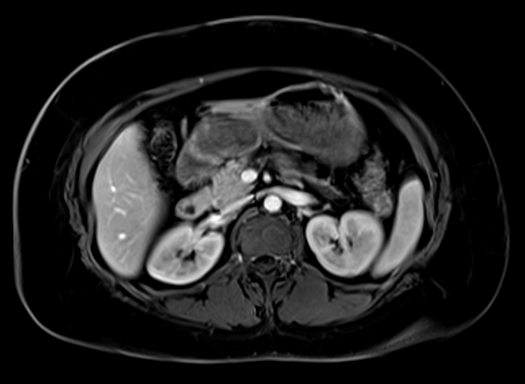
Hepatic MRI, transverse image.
T1 fat-sat after contrast, portal venous phase.
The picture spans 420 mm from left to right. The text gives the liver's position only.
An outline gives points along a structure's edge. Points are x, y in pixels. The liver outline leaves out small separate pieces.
Liver outline: 138,122 142,124 140,127 138,145 148,166 152,170 153,177 158,186 158,194 160,196 160,220 158,222 155,235 148,245 148,257 142,272 135,276 121,276 109,268 105,263 105,258 98,244 97,232 95,230 95,169 97,168 97,164 102,154 113,142 115,136 126,125. Another part of it: 250,97 256,97 257,101 253,106 245,109 233,109 229,111 227,109 217,109 215,107 217,103 225,100.